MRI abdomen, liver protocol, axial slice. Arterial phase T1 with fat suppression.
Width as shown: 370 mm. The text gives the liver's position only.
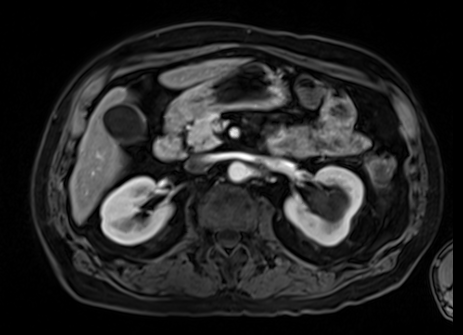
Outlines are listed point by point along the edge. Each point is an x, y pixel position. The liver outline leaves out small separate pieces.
The outline of the liver runs through 118,88 123,88 126,91 126,95 121,100 113,100 104,109 102,116 107,128 123,145 128,152 128,156 115,172 107,192 81,221 73,210 73,160 76,154 77,145 83,129 96,106 105,96. Another part of it: 205,63 220,65 207,74 199,76 192,81 182,83 170,83 161,75 170,71 180,70.